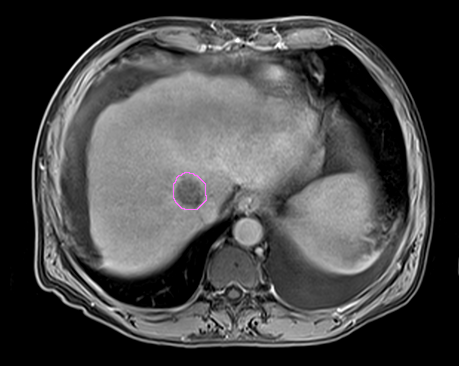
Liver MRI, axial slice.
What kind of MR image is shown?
Fat-suppressed T1, delayed phase.
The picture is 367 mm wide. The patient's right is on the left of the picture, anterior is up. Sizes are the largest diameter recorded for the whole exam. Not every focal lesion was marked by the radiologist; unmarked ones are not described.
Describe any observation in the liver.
A 28 mm lesion in segment 8 is seen. It is darker than the liver in the delayed phase. An enhancing capsule in the delayed phase was recorded for this lesion.
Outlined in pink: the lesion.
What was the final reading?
With all sequences, the radiologist's category is LI-RADS category LR-5 (definitely HCC). Biopsy showed hepatocellular carcinoma.